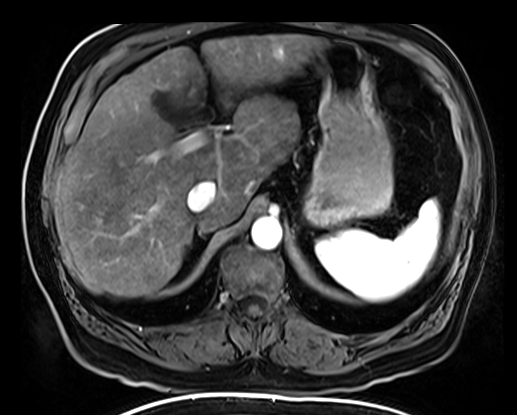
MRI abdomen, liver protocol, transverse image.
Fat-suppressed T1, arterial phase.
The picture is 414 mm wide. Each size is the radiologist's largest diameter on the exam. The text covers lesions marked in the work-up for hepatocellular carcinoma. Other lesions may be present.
Description: A 12 mm observation in segment 7 is seen. It shows arterial phase hyperenhancement. This image shows a 12 mm segment 3 observation. It enhances more than the liver in the arterial phase.
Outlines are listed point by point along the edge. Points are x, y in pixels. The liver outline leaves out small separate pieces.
IMPRESSION: Whole exam. The observation in segment 7: LR-3, presumed dysplastic nodule. The observation in segment 3: LR-5, HCC by imaging.
The liver's border passes through 272,37 308,38 317,40 321,45 283,76 267,82 253,83 242,89 247,93 278,97 292,105 298,115 299,124 297,139 292,148 258,183 243,210 233,220 203,233 198,219 194,221 178,267 163,283 141,294 120,293 96,283 80,268 70,250 62,220 63,188 70,158 83,139 89,121 106,93 158,57 189,50 201,77 189,97 158,86 152,87 147,94 149,104 173,133 174,140 167,150 176,158 211,140 231,137 238,131 237,94 216,78 205,45 208,42 232,39.